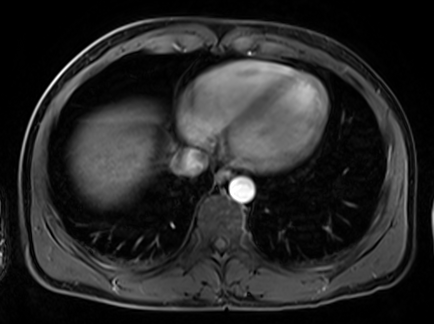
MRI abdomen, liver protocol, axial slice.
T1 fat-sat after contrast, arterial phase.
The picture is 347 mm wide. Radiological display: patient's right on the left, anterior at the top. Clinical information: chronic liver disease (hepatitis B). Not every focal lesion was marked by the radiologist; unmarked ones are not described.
Conclusion: No HCC was found on this exam.
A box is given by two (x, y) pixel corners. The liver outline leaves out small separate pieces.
Bounding box of the liver: (69, 100)-(173, 207).